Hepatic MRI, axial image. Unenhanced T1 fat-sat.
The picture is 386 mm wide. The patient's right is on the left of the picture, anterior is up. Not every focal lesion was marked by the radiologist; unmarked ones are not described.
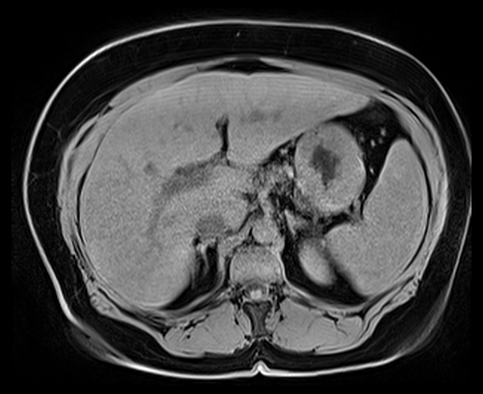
- Impression: No HCC was found on this exam. Known cirrhosis.